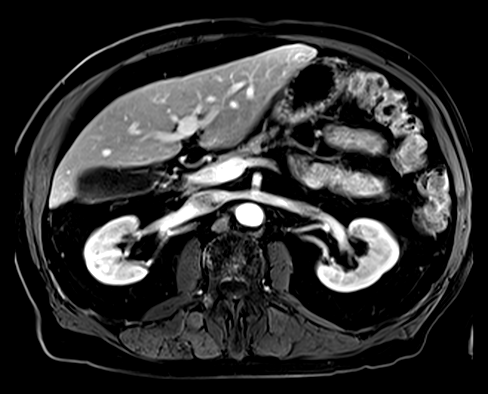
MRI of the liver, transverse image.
Fat-suppressed T1, portal venous phase.
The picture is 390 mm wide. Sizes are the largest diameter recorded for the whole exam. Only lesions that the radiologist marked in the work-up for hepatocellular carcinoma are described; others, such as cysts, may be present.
IMPRESSION: This patient had no HCC. Background: cirrhosis.